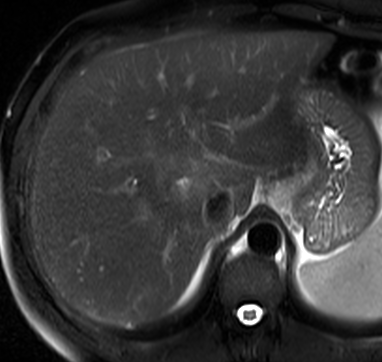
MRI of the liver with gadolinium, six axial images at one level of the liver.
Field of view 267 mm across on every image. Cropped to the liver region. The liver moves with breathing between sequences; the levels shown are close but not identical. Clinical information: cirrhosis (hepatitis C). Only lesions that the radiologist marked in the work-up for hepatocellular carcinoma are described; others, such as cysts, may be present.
Image 1 of 6: T2 fat-sat. The 22 mm segment VIII nodule cannot be told from the liver on T2.
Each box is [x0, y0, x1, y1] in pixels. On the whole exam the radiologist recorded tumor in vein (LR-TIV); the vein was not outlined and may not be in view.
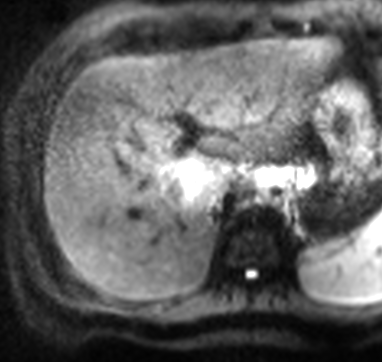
Image 2 of 6: DWI at high b-value, b600. The nodule in segment VIII is not visible on high b-value diffusion.
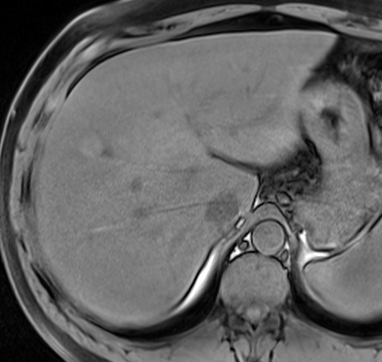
Image 3 of 6: Pre-contrast T1 with fat suppression. The nodule in segment VIII is slightly brighter than the liver on pre-contrast T1. Bounding box of the nodule in segment VIII: [81, 133, 103, 158].
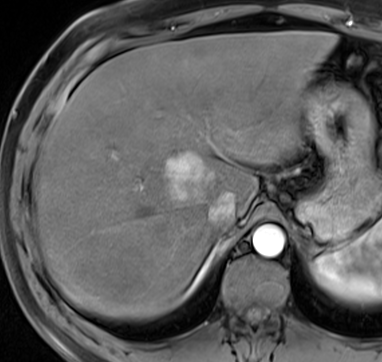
Image 4 of 6: Fat-suppressed T1, arterial phase. The nodule in segment VIII is not visible in the arterial phase.
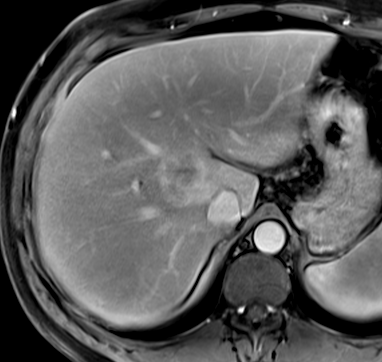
Image 5 of 6: T1 fat-sat after contrast, portal venous phase. The nodule in segment VIII cannot be told from the liver in the portal venous phase.
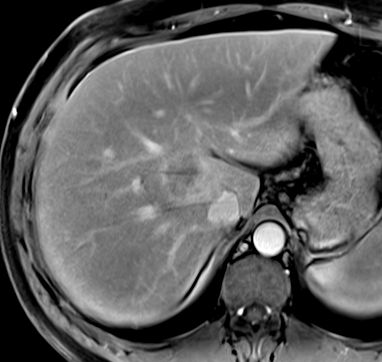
Image 6 of 6: Delayed phase T1 with fat suppression. The nodule in segment VIII is not visible in the delayed phase.
Conclusion: 22 mm segment VIII nodule. LI-RADS LR-3. Biopsy showed a dysplastic nodule. Another marked finding is a 70 mm mass in segment I (recorded as HCC).